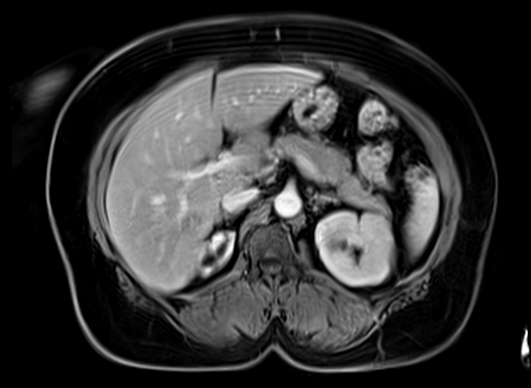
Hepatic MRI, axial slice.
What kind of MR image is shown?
Delayed phase T1 with fat suppression.
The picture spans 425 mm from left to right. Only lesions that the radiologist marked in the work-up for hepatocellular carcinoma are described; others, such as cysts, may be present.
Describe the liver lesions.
There is a lesion of 3.0 cm in segment 7. It washes out in the delayed phase. It is cut away from its widest part here.
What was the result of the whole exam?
Reading of the full exam: LR-5, definitely HCC. Tissue diagnosis: well differentiated HCC.